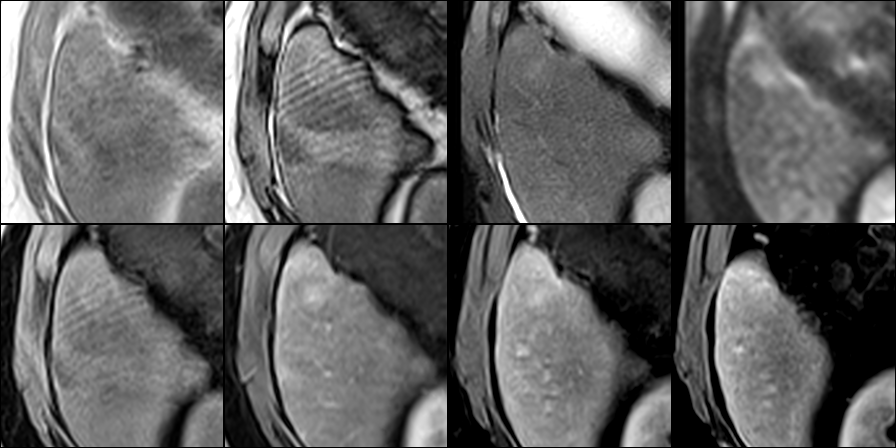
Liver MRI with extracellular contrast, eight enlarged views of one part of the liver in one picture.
Top row, left to right: in-phase T1; opposed-phase T1; fat-suppressed T2; high-b DWI. Bottom row: pre-contrast T1; arterial phase; portal venous phase; delayed phase.
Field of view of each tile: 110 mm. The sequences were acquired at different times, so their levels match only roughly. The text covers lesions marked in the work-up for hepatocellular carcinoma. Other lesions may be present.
{"findings": "There is a lesion of 18 mm in segment V. It is slightly brighter than the liver on T2. It is hyperintense on high b-value diffusion. It is visible on pre-contrast T1. It is hyperintense in the arterial phase. It remains hyperintense to the liver in the portal venous phase without washout and has no enhancing capsule. It shows no washout in the delayed phase.",
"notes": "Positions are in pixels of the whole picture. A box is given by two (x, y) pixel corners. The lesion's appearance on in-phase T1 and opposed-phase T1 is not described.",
"position": "On the portal venous phase tile, the lesion lies within (530, 285)-(550, 307).", "impression": "18 mm segment V lesion. LI-RADS LR-4. The major features alone give LR-3; ancillary features allow a step up to LR-4. Recorded as a presumed dysplastic nodule; not diagnosed as HCC."}